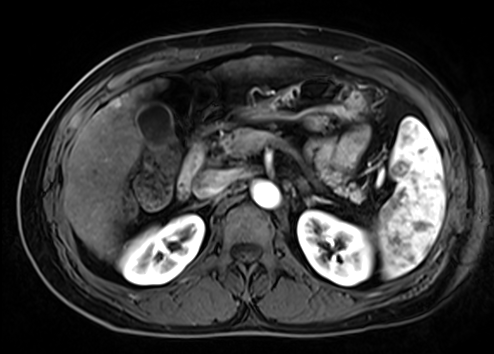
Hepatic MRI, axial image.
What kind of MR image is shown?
T1 fat-sat after contrast, arterial phase.
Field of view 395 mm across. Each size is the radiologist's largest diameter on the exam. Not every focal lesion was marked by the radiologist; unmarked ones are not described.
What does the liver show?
12 mm segment 5 lesion. It shows arterial phase hyperenhancement. This slice passes off its center.
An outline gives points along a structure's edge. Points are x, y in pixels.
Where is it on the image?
The outline of the lesion runs through 117,98 121,104 118,107 114,106 112,103 112,101.